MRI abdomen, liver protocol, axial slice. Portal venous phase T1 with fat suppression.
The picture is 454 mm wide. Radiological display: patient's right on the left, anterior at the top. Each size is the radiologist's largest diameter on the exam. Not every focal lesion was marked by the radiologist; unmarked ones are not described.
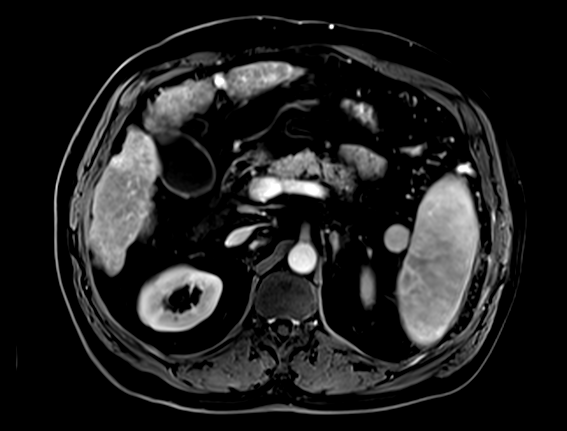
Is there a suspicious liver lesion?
A 48 mm segment 5 lesion is seen. It is brighter than the liver in the portal venous phase. The radiologist also recorded an enhancing capsule in the portal venous phase. Washout in the portal venous phase was recorded for this lesion but is not obvious on this image.
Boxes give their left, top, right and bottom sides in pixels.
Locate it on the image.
Position of the lesion: left=112, top=138, right=157, bottom=179.
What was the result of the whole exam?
On the whole exam it was read as LR-5, definitely HCC. Biopsy showed well differentiated hepatocellular carcinoma.